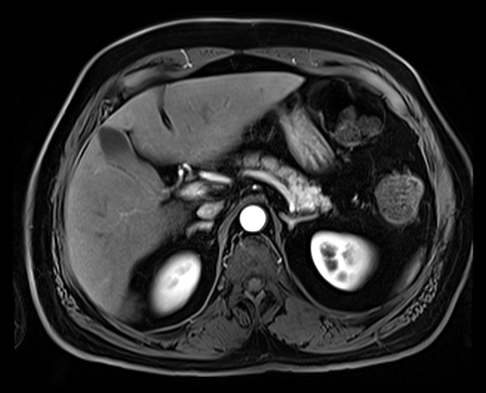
MRI of the liver, transverse image.
T1 fat-sat after contrast, arterial phase.
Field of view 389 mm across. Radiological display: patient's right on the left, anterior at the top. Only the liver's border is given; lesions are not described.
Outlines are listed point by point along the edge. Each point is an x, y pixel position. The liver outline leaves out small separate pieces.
The outline of the liver runs through 95,141 103,164 112,170 127,176 145,194 150,202 161,206 178,203 185,209 191,209 182,223 164,233 151,247 136,253 126,264 123,272 122,288 132,295 138,303 137,313 127,318 124,318 107,306 103,305 89,293 75,270 74,259 72,257 71,230 69,228 69,205 71,203 72,189 80,166. A separate part of the liver in this plane: 277,74 300,76 302,80 291,86 279,97 268,103 251,119 243,123 238,130 238,138 235,143 218,161 212,165 190,158 155,158 139,148 130,128 122,128 108,123 123,108 154,92 154,106 156,108 157,117 169,132 175,132 176,126 170,119 166,109 167,94 172,86 184,86 186,84 212,84 228,80 242,80 245,78 274,76.